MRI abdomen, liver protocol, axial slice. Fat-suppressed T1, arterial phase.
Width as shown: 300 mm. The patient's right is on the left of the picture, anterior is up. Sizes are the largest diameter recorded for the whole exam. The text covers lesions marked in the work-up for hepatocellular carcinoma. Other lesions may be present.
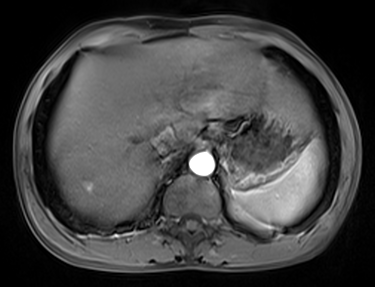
Description: 10 mm segment VII lesion. It is hyperintense in the arterial phase.